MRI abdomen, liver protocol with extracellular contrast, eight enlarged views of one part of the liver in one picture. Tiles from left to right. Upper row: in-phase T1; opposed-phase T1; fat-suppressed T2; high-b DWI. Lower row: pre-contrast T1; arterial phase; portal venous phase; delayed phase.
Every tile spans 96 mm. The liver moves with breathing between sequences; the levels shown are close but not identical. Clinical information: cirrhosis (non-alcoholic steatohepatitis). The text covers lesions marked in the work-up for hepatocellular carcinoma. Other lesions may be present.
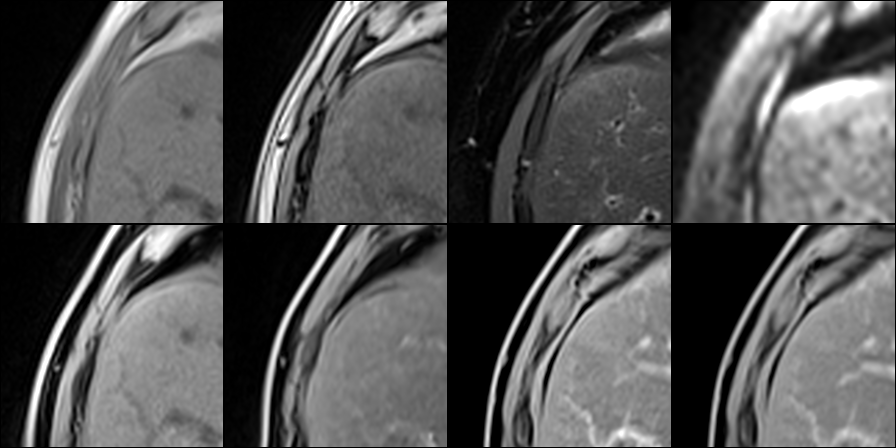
- Impression: No hepatocellular carcinoma was diagnosed in this patient.